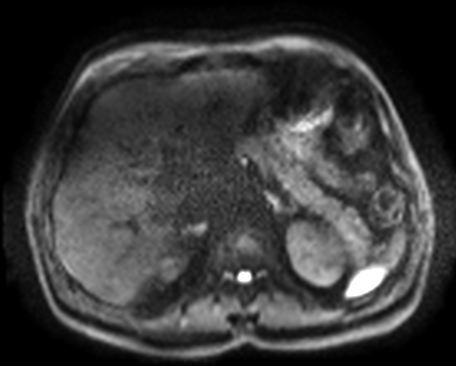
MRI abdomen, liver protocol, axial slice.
DWI at high b-value (b = 800).
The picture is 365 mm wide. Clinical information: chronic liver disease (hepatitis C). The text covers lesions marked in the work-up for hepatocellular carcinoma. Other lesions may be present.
{"impression": "No hepatocellular carcinoma was diagnosed in this patient."}